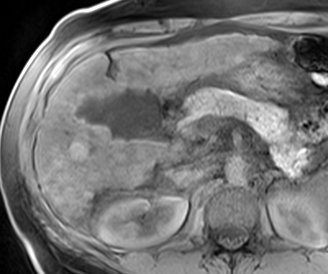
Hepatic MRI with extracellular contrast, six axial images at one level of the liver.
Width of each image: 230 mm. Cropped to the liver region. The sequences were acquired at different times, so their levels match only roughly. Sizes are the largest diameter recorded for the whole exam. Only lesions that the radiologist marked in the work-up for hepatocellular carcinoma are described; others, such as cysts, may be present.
1. Fat-suppressed T1 before contrast. A 16 mm observation in segment V is hyperintense on pre-contrast T1.
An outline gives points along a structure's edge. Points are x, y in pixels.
Outline of the observation: (72, 143) (79, 143) (88, 152) (88, 156) (83, 161) (77, 161) (71, 158).
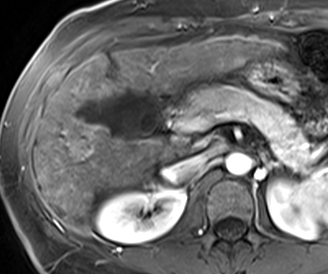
2. Arterial phase T1 with fat suppression. The observation is hyperintense in the arterial phase. Outline of the observation: (77, 141) (85, 141) (88, 144) (88, 152) (86, 156) (81, 159) (77, 159) (71, 154) (71, 147).
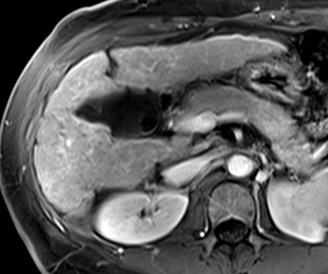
3. T1 fat-sat after contrast, portal venous phase. The observation has no correlate in the portal venous phase.
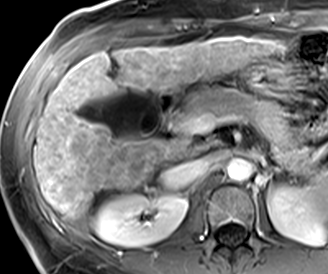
4. T1 fat-sat after contrast, delayed phase. The observation cannot be told from the liver in the delayed phase.
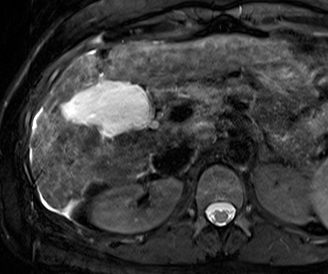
5. T2 fat-sat. The observation is not visible on T2.
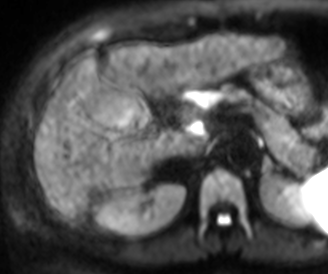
6. Diffusion-weighted, high b-value (b = 600). The observation cannot be told from the liver on high b-value diffusion.
IMPRESSION: Observation of 16 mm in segment V. Major LI-RADS features recorded: arterial phase hyperenhancement. LR-3, intermediate probability of malignancy. The radiologist's working diagnosis was a dysplastic nodule.